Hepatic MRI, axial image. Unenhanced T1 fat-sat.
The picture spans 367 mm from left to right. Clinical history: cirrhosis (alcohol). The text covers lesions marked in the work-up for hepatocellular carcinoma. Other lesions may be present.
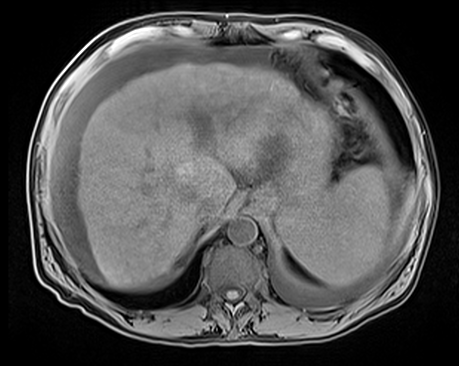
- Findings: This image shows a 24 mm lesion in segment VIII. It is hyperintense on pre-contrast T1.
- Impression: Reading of the full exam: LI-RADS category LR-5 (definitely HCC). Biopsy showed hepatocellular carcinoma.